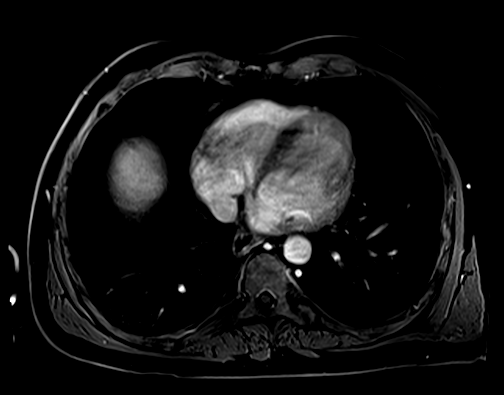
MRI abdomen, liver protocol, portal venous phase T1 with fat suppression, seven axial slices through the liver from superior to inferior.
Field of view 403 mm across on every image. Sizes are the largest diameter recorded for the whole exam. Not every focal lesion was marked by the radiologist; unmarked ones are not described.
1.
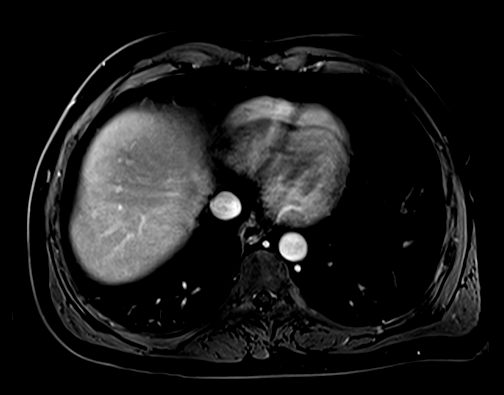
2.
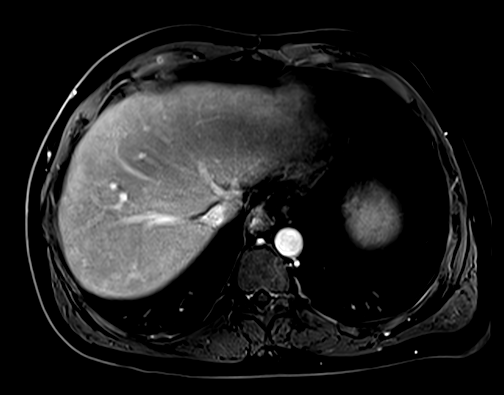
3.
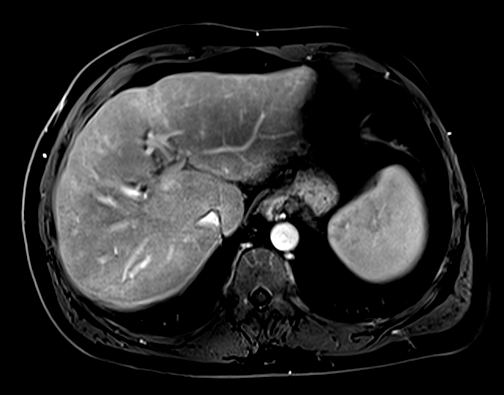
4.
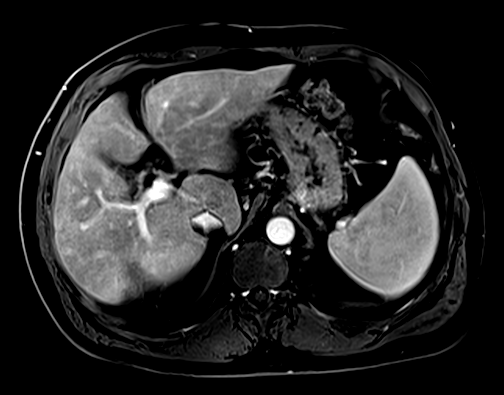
5.
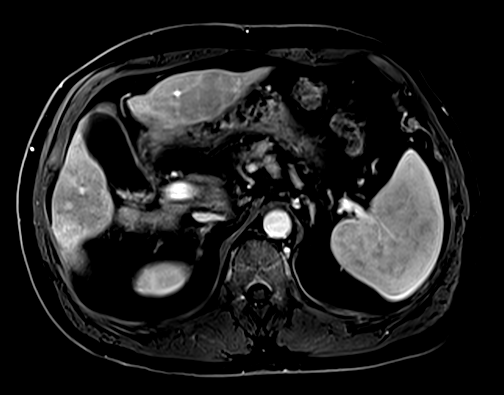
6.
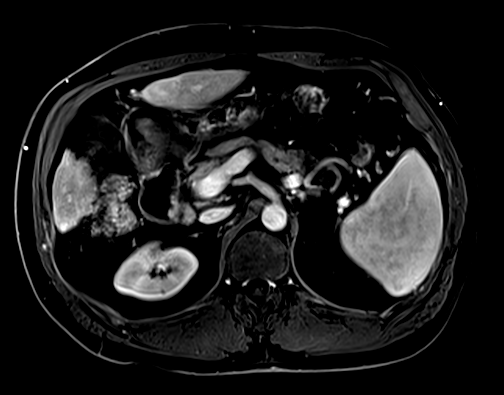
7.
This patient had no HCC. The liver is cirrhotic.